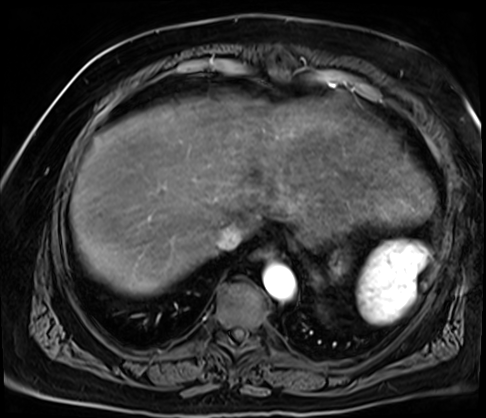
Liver MRI, axial image.
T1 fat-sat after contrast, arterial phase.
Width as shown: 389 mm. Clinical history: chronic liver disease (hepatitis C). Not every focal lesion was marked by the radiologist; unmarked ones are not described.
IMPRESSION: This patient had no HCC.
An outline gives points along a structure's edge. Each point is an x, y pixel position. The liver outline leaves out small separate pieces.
The liver's border passes through 219,94 240,96 251,99 255,102 272,105 284,105 307,98 333,98 347,101 368,111 392,131 411,152 430,186 432,195 430,211 419,221 410,225 398,227 367,227 351,230 332,240 313,247 309,247 303,243 289,222 270,215 260,215 253,229 245,237 242,236 231,224 217,230 212,235 211,239 220,252 199,262 163,288 149,291 136,291 105,280 93,270 87,261 77,232 74,197 78,174 85,153 104,133 151,107 180,98.